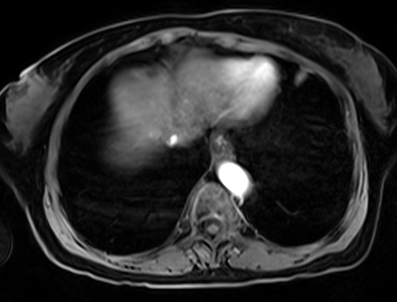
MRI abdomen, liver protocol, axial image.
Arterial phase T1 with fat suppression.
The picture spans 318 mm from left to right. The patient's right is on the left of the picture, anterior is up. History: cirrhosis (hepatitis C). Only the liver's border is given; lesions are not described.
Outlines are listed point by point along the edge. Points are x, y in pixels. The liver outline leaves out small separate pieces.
The liver's border passes through 191,62 203,65 214,104 214,108 203,120 200,130 194,136 189,138 183,138 177,132 172,131 168,133 161,143 155,148 139,156 124,153 121,149 122,126 116,97 118,85 129,77 137,74 149,73 169,76 174,74 182,66.